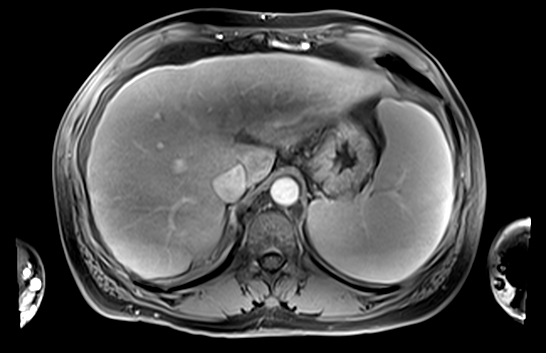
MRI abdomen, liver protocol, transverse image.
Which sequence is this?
T1 fat-sat after contrast, portal venous phase.
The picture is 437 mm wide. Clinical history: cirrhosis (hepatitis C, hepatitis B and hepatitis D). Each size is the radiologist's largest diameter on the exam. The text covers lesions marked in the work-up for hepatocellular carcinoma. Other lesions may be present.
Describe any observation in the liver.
A 1.8 cm lesion in segment 7 is seen. It is partly darker than the liver in the portal venous phase (subtle washout). It is cut away from its widest part here. The radiologist also recorded an enhancing capsule in the portal venous phase. There is a 1.2 cm segment 4 lesion. It washes out in the portal venous phase. This slice passes off its center. An enhancing capsule in the portal venous phase was recorded for this lesion.
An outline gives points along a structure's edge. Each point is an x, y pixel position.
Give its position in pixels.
Outline of the lesion in segment 7: (126, 182) (133, 183) (135, 187) (133, 192) (128, 192) (124, 188) (124, 184). Outline of the lesion in segment 4: (180, 103) (186, 103) (187, 108) (185, 110) (180, 108).